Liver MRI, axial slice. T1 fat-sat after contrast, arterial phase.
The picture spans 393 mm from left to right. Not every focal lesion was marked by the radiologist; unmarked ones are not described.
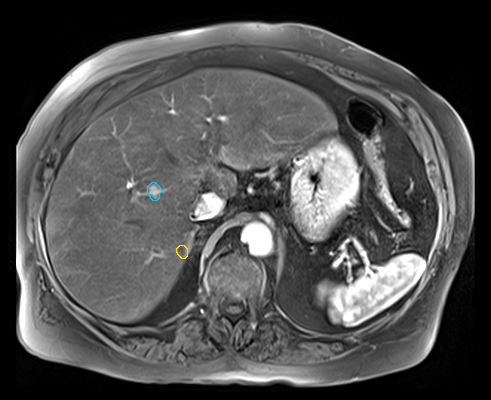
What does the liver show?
There is a lesion of 13 mm in segment VIII. It is hyperenhancing in the arterial phase. There is a 12 mm lesion in segment VI. It is darker than the liver in the arterial phase. It is cut away from its widest part here. Arterial phase hyperenhancement was recorded for this lesion but is not obvious on this image.
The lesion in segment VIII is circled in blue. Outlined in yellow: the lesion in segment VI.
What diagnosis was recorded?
Whole exam. The lesion in segment VIII: LR-5, HCC by imaging. The lesion in segment VI: LR-5, HCC by imaging.